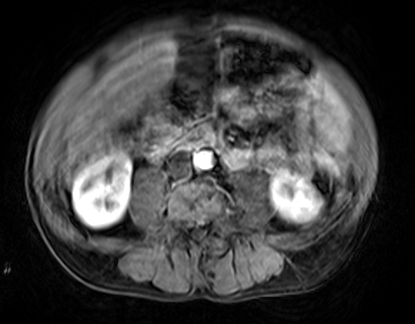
MRI of the liver, axial image.
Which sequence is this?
Arterial phase T1 with fat suppression.
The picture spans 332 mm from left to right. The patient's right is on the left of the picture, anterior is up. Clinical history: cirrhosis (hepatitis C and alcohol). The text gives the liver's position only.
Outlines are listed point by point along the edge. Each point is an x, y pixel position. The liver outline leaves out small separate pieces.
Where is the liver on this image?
The liver's border passes through 165,45 170,45 168,67 165,74 152,85 132,97 117,110 104,127 92,134 70,160 73,130 83,107 98,89 118,70 137,57.